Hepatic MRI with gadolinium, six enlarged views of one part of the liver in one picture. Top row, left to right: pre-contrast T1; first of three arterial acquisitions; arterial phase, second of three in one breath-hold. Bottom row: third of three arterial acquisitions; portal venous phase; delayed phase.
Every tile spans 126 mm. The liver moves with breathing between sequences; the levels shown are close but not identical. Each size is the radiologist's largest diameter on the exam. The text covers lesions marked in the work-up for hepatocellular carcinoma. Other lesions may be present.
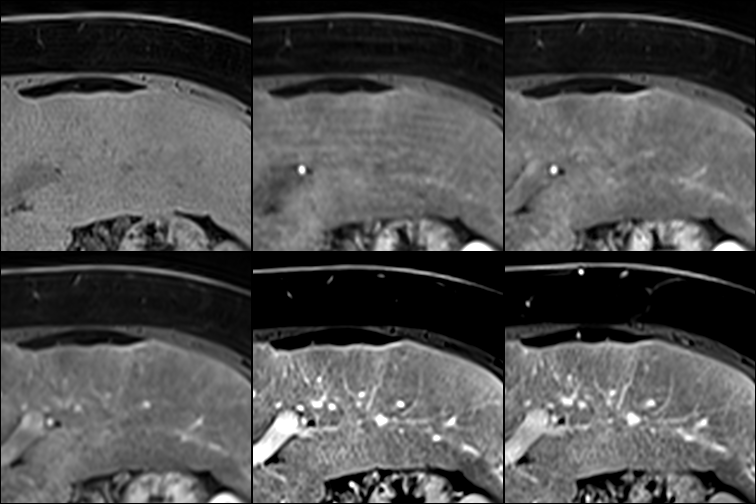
Summary: No hepatocellular carcinoma was diagnosed in this patient. Known cirrhosis.